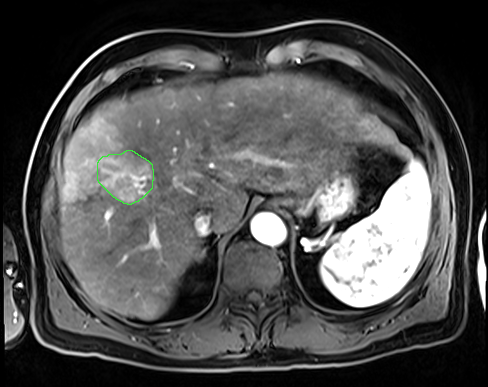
Liver MRI, axial slice.
Fat-suppressed T1, arterial phase.
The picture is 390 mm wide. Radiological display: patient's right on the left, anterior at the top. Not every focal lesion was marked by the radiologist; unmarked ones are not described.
An observation of 70 mm in segment 8 is seen. It enhances more than the liver in the arterial phase. It is cut away from its widest part here.
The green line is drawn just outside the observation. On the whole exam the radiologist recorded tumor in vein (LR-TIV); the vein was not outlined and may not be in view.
Recorded as hepatocellular carcinoma.